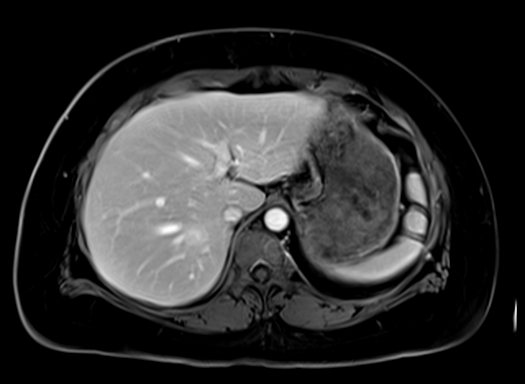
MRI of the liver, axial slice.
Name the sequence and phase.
T1 fat-sat after contrast, portal venous phase.
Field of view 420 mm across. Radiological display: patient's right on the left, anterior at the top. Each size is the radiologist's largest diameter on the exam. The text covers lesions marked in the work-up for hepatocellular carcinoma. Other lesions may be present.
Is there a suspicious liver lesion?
There is a nodule of 21 mm in segment 7. It is brighter than the liver in the portal venous phase and has no enhancing capsule. Washout in the portal venous phase was recorded for this lesion but is not obvious on this image.
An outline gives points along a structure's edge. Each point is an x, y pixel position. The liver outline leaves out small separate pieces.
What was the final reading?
Reading of the full exam: LR-5, definitely HCC. Biopsy showed well differentiated hepatocellular carcinoma.
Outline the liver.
Liver outline: (270, 90) (308, 90) (315, 92) (319, 96) (320, 102) (319, 117) (312, 130) (309, 147) (302, 160) (289, 173) (276, 176) (255, 186) (262, 190) (265, 199) (260, 207) (252, 208) (237, 220) (229, 243) (219, 286) (211, 297) (197, 306) (155, 306) (144, 304) (142, 301) (112, 288) (102, 275) (87, 240) (87, 197) (89, 195) (90, 179) (98, 152) (107, 139) (131, 115) (141, 112) (152, 103) (165, 98) (194, 92) (249, 94).